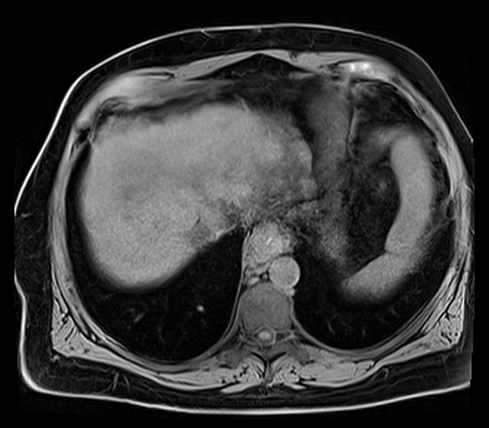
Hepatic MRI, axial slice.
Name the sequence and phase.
Pre-contrast T1 with fat suppression.
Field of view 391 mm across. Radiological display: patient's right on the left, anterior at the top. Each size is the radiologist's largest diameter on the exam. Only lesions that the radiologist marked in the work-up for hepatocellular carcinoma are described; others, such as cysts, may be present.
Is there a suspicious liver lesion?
This patient had no HCC. The liver is cirrhotic.